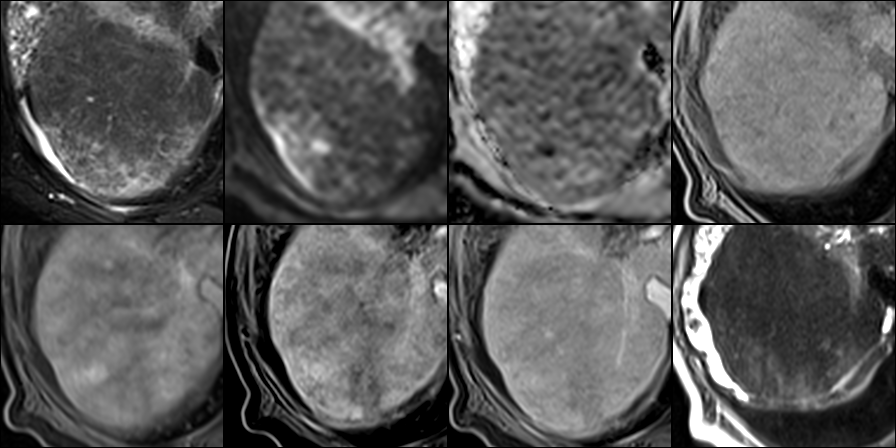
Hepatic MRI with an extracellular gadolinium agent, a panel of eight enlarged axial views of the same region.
Tiles from left to right. Upper row: fat-suppressed T2; high-b DWI; ADC map; pre-contrast T1. Lower row: arterial phase; portal venous phase; delayed phase; T2 HASTE.
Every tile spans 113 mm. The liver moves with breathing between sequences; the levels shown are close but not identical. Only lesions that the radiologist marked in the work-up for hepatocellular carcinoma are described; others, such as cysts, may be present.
Description: This image shows a 13 mm nodule in segment 7. It is hyperintense on high b-value diffusion. It has a lower ADC than the liver. It enhances more than the liver in the arterial phase. It remains hyperintense to the liver in the portal venous phase without washout and shows no capsule. It is partly darker than the liver in the delayed phase (subtle washout). It is not visible on pre-contrast T1. The lesion's high signal on diffusion with a low ADC indicates restricted diffusion.
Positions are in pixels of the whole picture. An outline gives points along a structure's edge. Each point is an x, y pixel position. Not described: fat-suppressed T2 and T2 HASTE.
On the portal venous phase tile, the outline of the nodule runs through 313,362 327,362 332,367 327,380 318,380 310,374.
Summary: Nodule of 13 mm in segment 7. Major LI-RADS features recorded: arterial phase hyperenhancement and washout. LI-RADS LR-5. Biopsy showed moderately differentiated hepatocellular carcinoma.